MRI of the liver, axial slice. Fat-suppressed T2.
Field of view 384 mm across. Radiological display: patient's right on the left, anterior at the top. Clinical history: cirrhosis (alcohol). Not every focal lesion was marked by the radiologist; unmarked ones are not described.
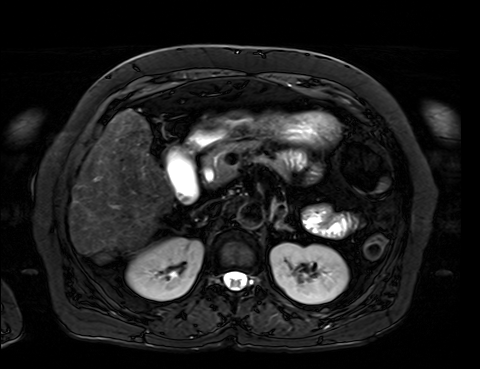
Summary: No HCC was found on this exam.